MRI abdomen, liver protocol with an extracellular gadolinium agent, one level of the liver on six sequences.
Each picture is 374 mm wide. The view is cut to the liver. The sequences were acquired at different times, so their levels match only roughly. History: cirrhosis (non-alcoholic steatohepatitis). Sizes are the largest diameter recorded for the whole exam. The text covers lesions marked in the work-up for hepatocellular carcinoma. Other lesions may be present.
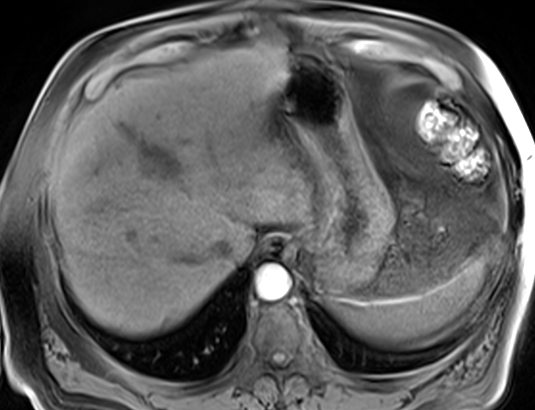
(1/6) Fat-suppressed T1 before contrast.
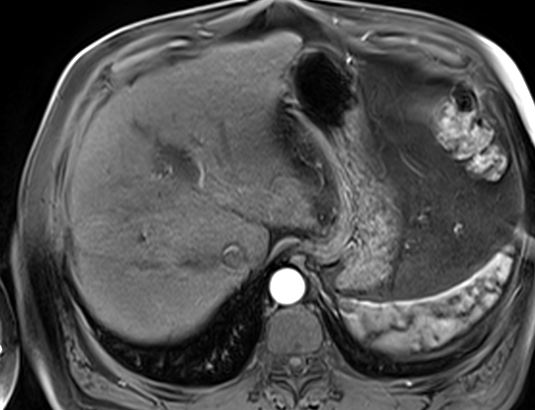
(2/6) Fat-suppressed T1, arterial phase.
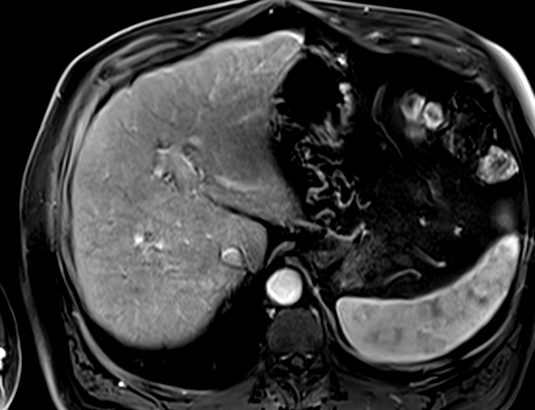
(3/6) T1 fat-sat after contrast, portal venous phase.
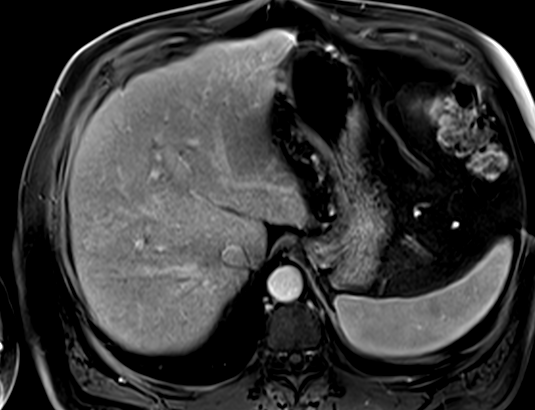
(4/6) T1 fat-sat after contrast, delayed phase.
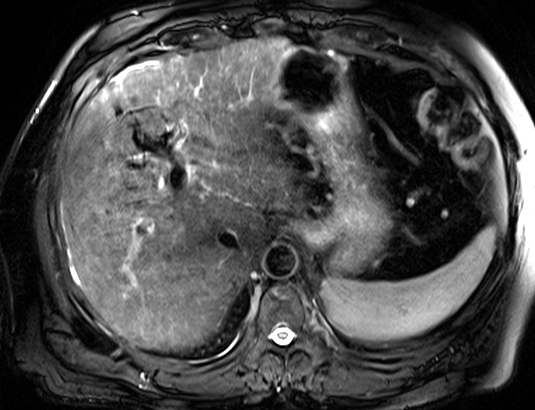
(5/6) T2 fat-sat.
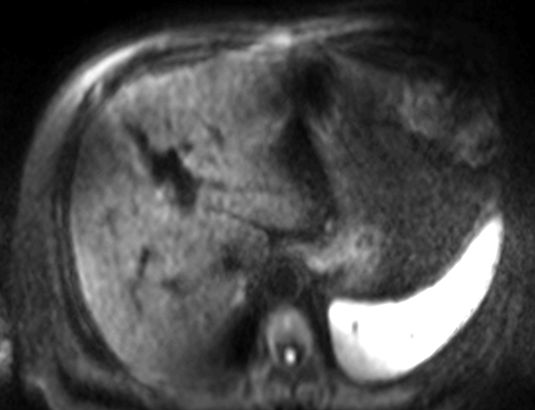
(6/6) Diffusion-weighted, high b-value (b = 600 s/mm²).
IMPRESSION: No hepatocellular carcinoma was diagnosed in this patient.